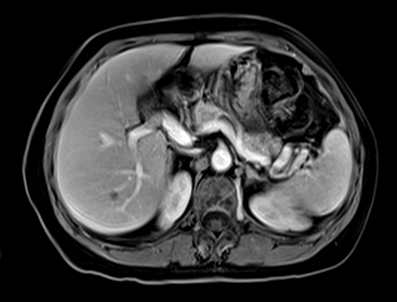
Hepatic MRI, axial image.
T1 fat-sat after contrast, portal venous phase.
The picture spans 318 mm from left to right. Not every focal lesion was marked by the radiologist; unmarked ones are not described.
- Findings: An observation of 14 mm in segment VI is seen. It shows washout in the portal venous phase.
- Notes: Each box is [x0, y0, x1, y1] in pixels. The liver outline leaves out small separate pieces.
- Position: Bounding box of the observation: [108, 191, 119, 200].
- Impression: With all sequences, the radiologist's category is LI-RADS category LR-M (probably or definitely malignant, not specific for HCC). Tissue diagnosis: moderately differentiated HCC.
The liver lies within [59, 46, 188, 233]. A separate part of the liver in this plane: [190, 44, 252, 68].